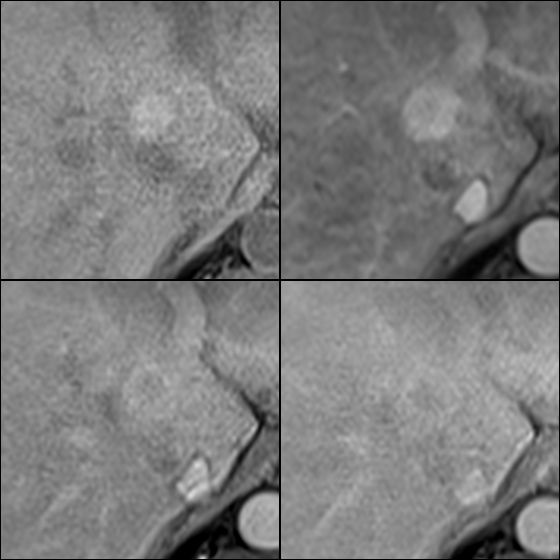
MRI abdomen, liver protocol with extracellular contrast, a panel of four enlarged axial views of the same region.
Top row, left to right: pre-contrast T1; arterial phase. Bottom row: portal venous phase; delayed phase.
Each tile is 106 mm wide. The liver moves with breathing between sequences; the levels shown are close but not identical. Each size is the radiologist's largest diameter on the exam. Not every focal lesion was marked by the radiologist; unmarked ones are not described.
{"findings": "This image shows a nodule of 24 mm in segment 8. It is brighter than the liver on pre-contrast T1. It is hyperintense in the arterial phase. It has nearly the same signal as the liver in the portal venous phase and has an enhancing capsule. It is partly darker than the liver in the delayed phase (subtle washout).", "impression": "24 mm nodule in segment 8. Major features: arterial phase hyperenhancement, washout and an enhancing capsule. LR-5, definitely HCC. Tissue diagnosis: HCC. Another marked finding is a 28 mm nodule in segment 8 (LR-5, biopsy-proven HCC)."}